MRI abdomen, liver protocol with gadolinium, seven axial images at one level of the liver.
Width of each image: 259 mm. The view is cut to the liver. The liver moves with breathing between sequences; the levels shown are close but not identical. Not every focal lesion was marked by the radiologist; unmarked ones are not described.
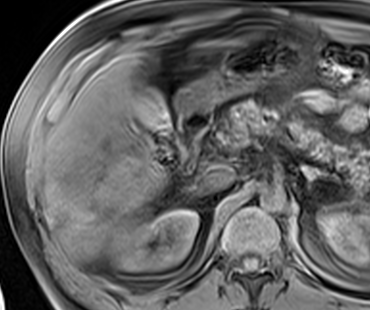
Image 1: Pre-contrast T1 with fat suppression.
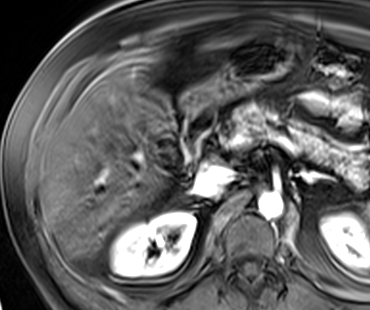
Image 2: T1 fat-sat after contrast, arterial phase.
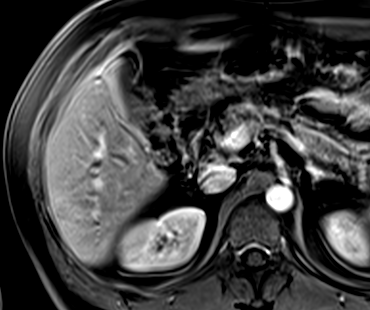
Image 3: Portal venous phase T1 with fat suppression.
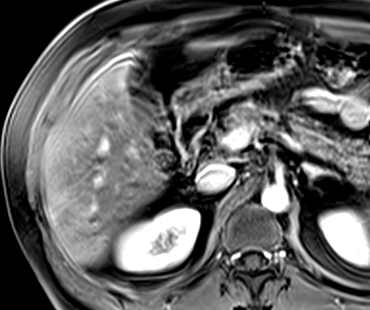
Image 4: Fat-suppressed T1, delayed phase.
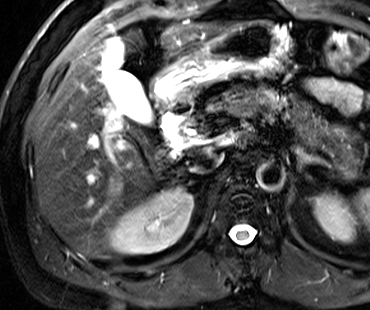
Image 5: T2 with fat suppression.
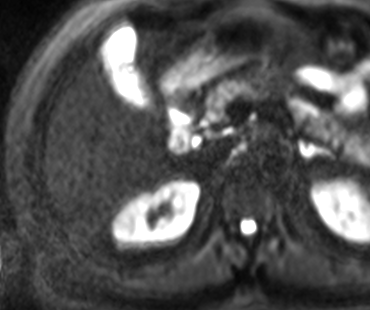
Image 6: DWI at high b-value (b = 600).
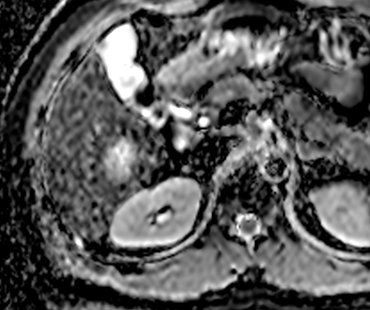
Image 7: Apparent diffusion coefficient map.
IMPRESSION: No HCC was found on this exam. Known cirrhosis.